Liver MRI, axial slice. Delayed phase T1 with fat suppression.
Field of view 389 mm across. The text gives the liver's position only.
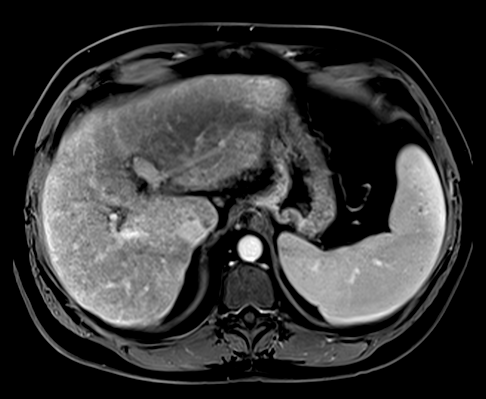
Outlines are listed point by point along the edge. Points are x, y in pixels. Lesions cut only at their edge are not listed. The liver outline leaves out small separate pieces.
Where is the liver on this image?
Liver outline: (194, 76) (280, 77) (284, 85) (282, 88) (282, 101) (281, 109) (279, 111) (278, 127) (269, 144) (252, 167) (227, 181) (204, 189) (206, 193) (210, 194) (214, 198) (218, 206) (218, 213) (215, 216) (216, 219) (211, 230) (200, 241) (196, 248) (192, 269) (186, 282) (181, 288) (180, 294) (166, 321) (160, 324) (132, 325) (99, 315) (86, 303) (74, 296) (66, 285) (57, 277) (43, 244) (43, 235) (41, 233) (41, 190) (43, 188) (44, 174) (59, 149) (63, 139) (77, 120) (104, 105) (129, 98) (135, 93) (145, 92) (161, 84) (171, 83) (176, 80) (184, 80).